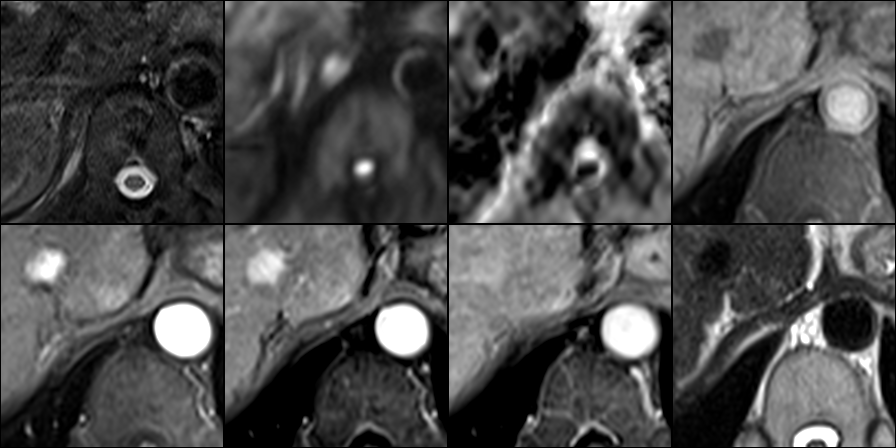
MRI abdomen, liver protocol with an extracellular gadolinium agent, a panel of eight enlarged axial views of the same region.
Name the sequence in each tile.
Top row, left to right: fat-suppressed T2; high-b DWI; ADC map; pre-contrast T1. Bottom row: arterial phase; portal venous phase; delayed phase; T2 HASTE.
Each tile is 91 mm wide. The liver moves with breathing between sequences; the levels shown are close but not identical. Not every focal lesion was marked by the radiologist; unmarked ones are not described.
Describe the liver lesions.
There is an observation of 17 mm in segment I. It is hyperintense on high b-value diffusion. It is about isointense to the liver on pre-contrast T1. It is hyperenhancing in the arterial phase. It stays brighter than the liver in the portal venous phase (no washout). It is brighter than the liver in the delayed phase. An enhancing capsule in the delayed phase was recorded for this lesion. Washout in the delayed phase was recorded for this lesion but is not obvious on these views.
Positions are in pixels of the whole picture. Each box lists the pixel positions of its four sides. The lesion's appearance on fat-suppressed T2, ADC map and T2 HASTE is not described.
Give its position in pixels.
On the arterial phase tile, the observation lies within left=97, top=286, right=125, bottom=311. On the high-b DWI tile, the observation lies within left=320, top=52, right=352, bottom=90.
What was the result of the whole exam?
17 mm observation in segment I. Major LI-RADS features recorded: arterial phase hyperenhancement, washout and an enhancing capsule. LR-5 (definitely HCC). HCC by imaging criteria.